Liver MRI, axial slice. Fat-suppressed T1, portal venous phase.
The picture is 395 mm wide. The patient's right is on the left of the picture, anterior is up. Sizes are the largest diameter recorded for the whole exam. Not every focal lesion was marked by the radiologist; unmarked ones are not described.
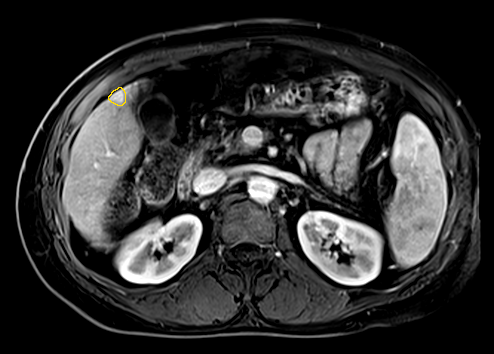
Description: 12 mm observation in segment 5. It is brighter than the liver in the portal venous phase and has no enhancing capsule. The radiologist also recorded washout in the portal venous phase, which is hard to see on this image.
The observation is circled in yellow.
Conclusion: On the whole exam it was read as LI-RADS category LR-5 (definitely HCC). HCC by imaging criteria.